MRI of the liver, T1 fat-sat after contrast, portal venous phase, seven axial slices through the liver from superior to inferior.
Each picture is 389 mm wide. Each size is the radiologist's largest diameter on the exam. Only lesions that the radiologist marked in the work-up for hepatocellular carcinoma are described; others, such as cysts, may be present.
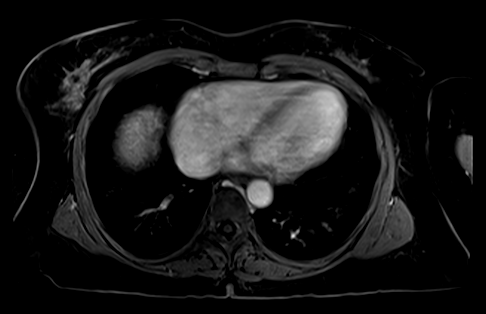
Image 1 of 7
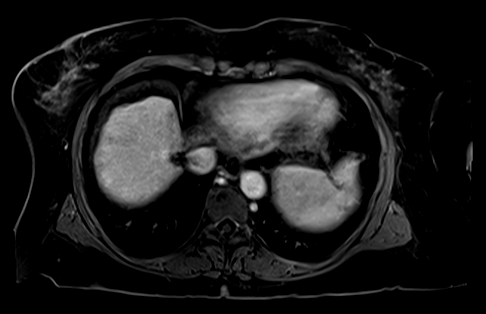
Image 2 of 7
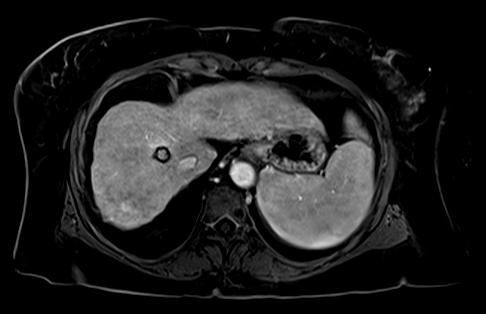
Image 3 of 7: An 11 mm nodule in segment 8 stays brighter than the liver in the portal venous phase (no washout) and has no enhancing capsule.
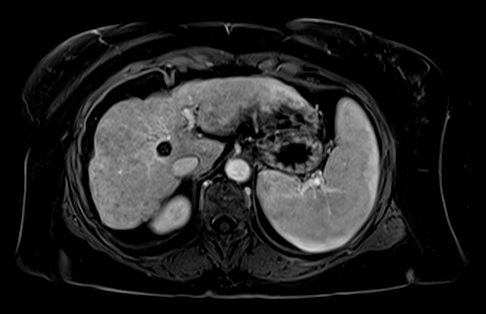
Image 4 of 7
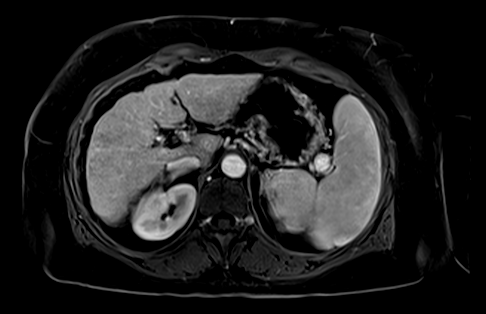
Image 5 of 7
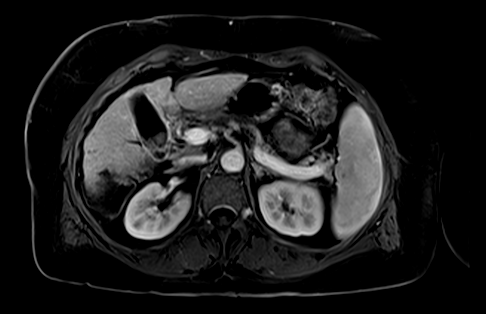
Image 6 of 7
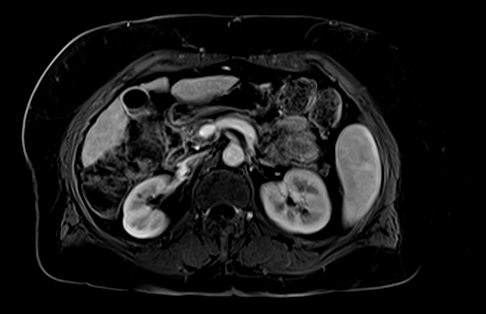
Image 7 of 7
{"findings": "The 13 mm segment 5 nodule has no correlate in the portal venous phase.", "impression": "Marked on the whole exam (two): 13 mm segment 5 nodule, LR-4, biopsy-proven HCC; nodule of 11 mm in segment 8, LR-3, presumed dysplastic nodule. Recorded pattern: single tumor; Barcelona criteria: very early stage. Known cirrhosis. The radiologist recorded extensive cirrhotic distortion and a nodular contour."}